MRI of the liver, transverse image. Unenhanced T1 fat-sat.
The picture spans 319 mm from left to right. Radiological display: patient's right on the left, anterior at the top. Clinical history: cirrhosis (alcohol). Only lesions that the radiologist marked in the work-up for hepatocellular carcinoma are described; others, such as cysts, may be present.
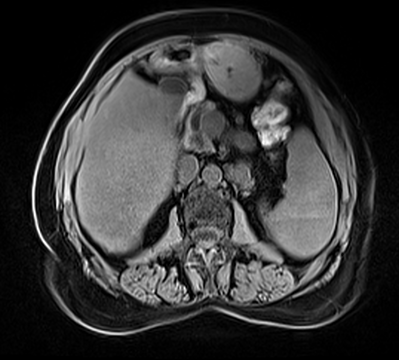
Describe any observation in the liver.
No hepatocellular carcinoma was diagnosed in this patient.